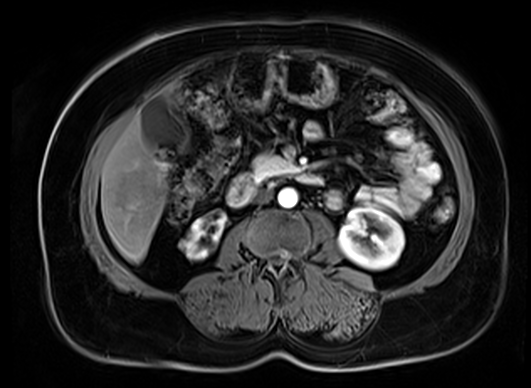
MRI abdomen, liver protocol, axial image.
T1 fat-sat after contrast, arterial phase.
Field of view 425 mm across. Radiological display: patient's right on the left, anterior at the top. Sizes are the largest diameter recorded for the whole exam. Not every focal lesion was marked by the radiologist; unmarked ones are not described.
Findings: A nodule of 18 mm in segment V is seen. It is hyperenhancing in the arterial phase. This slice passes off its center.
IMPRESSION: On the whole exam it was read as LI-RADS LR-5. Diagnosed as hepatocellular carcinoma on imaging.